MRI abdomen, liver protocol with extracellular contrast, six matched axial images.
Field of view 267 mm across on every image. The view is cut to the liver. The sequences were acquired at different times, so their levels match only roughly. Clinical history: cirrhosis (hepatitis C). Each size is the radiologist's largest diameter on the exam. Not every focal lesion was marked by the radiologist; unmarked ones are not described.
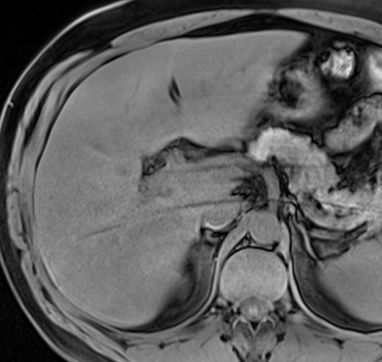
Image 1: Unenhanced T1 fat-sat. A 7.0 cm lesion in segment I is darker than the liver on pre-contrast T1.
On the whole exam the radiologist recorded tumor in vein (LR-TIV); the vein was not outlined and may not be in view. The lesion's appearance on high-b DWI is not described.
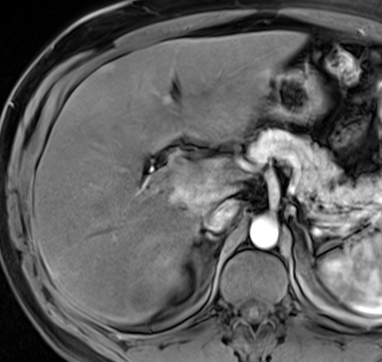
Image 2: Fat-suppressed T1, arterial phase. The lesion in segment I enhances more than the liver in the arterial phase.
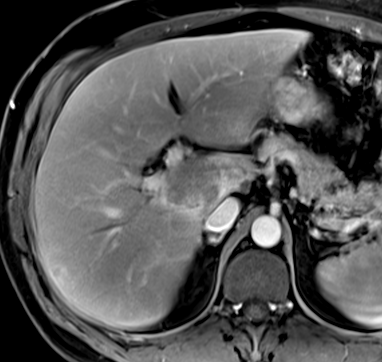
Image 3: T1 fat-sat after contrast, portal venous phase. The lesion in segment I is partly darker than the liver in the portal venous phase (subtle washout) and is bordered by an enhancing capsule.
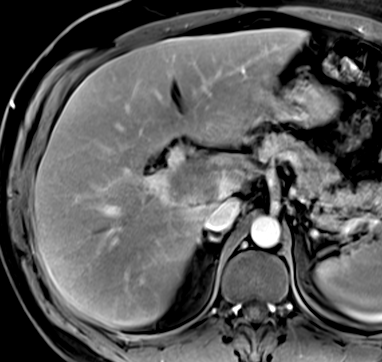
Image 4: T1 fat-sat after contrast, delayed phase. The lesion in segment I washes out in the delayed phase.
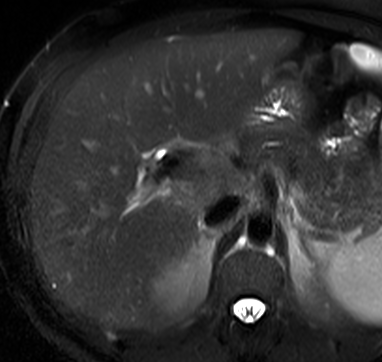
Image 5: T2 with fat suppression. The lesion in segment I is mildly hyperintense on T2.
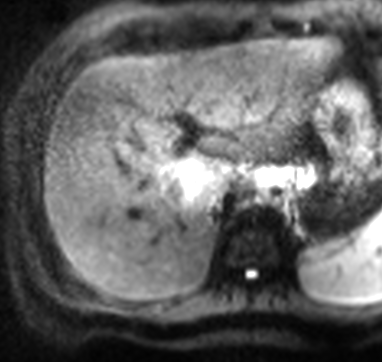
Image 6: Diffusion-weighted, high b-value (b = 600 s/mm²).
IMPRESSION: 7.0 cm lesion in segment I. Also recorded: mosaic architecture. Recorded diagnosis: HCC. A further 1.9 cm segment VII lesion is also in view (LR-5, biopsy-proven HCC).